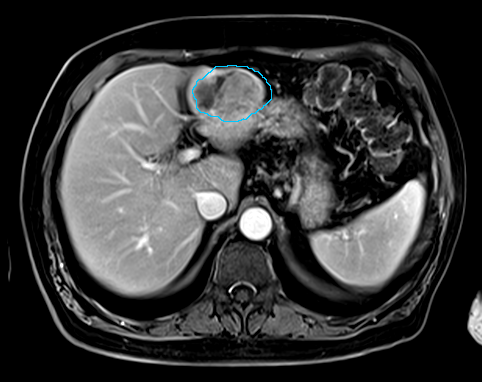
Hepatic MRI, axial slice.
Fat-suppressed T1, portal venous phase.
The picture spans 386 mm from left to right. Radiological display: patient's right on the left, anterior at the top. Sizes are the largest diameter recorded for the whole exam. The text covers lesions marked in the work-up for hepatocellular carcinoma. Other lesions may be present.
This image shows an observation of 62 mm in segments 2 and 3. It is darker than the liver in the portal venous phase (washout). The radiologist also recorded an enhancing capsule in the portal venous phase.
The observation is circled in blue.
On the whole exam it was read as LR-5, definitely HCC. HCC by imaging criteria.